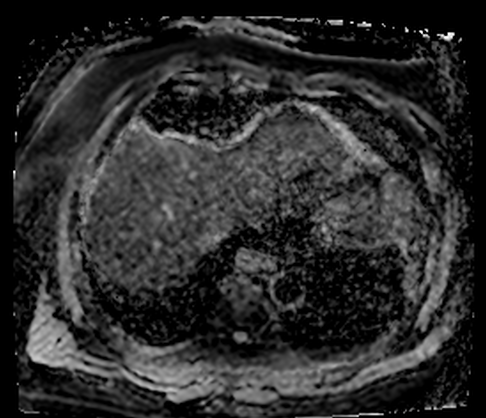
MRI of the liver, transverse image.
ADC map.
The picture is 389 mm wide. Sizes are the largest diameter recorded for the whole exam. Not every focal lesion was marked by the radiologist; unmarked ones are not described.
Impression: No HCC was found on this exam. Chronic liver disease without cirrhosis.